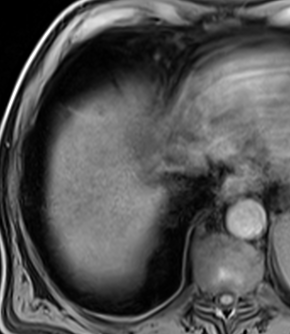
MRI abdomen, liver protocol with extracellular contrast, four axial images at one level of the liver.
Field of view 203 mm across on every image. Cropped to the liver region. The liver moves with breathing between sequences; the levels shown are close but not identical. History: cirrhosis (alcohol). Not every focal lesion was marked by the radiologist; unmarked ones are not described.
1. Fat-suppressed T1 before contrast. The lesion of 9 mm in segment VIII has no correlate on pre-contrast T1.
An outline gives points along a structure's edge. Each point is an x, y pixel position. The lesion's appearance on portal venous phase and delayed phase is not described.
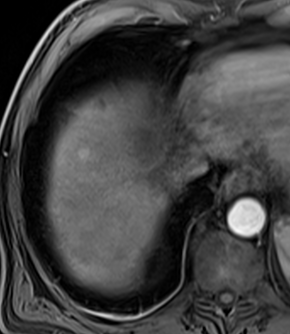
2. T1 fat-sat after contrast, arterial phase. The lesion enhances more than the liver in the arterial phase. The outline of the lesion runs through 82,147 88,147 90,154 86,158 79,154 79,149.
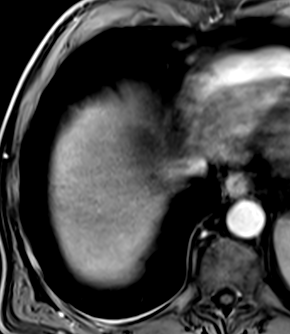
3. T1 fat-sat after contrast, portal venous phase.
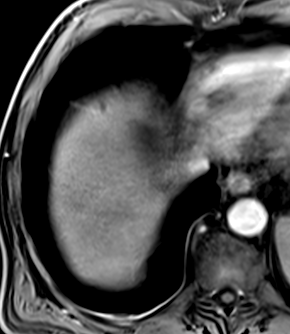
4. Fat-suppressed T1, delayed phase.
Major features: arterial phase hyperenhancement and washout. LI-RADS category LR-4 (probably HCC). The radiologist's working diagnosis was a dysplastic nodule.